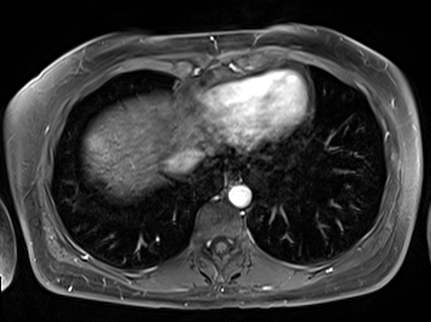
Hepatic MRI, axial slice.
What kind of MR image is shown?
T1 fat-sat after contrast, arterial phase.
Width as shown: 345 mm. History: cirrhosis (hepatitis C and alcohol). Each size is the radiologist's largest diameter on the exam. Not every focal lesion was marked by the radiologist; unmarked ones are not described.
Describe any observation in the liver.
There is a nodule of 16 mm in segment VIII. It is brighter than the liver in the arterial phase.
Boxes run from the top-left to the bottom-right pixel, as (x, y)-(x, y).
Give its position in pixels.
Bounding box of the nodule: (87, 137)-(103, 151).
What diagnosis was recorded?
On the whole exam it was read as LR-5 (definitely HCC). HCC by imaging criteria.